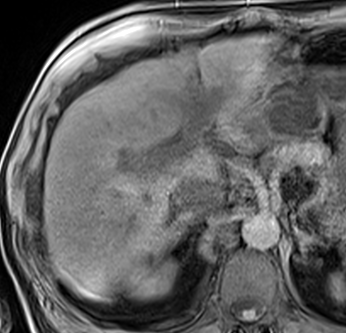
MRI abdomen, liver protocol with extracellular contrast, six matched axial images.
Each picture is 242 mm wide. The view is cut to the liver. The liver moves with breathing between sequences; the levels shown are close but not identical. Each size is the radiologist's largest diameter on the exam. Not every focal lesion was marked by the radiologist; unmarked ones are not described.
(1/6) Unenhanced T1 fat-sat.
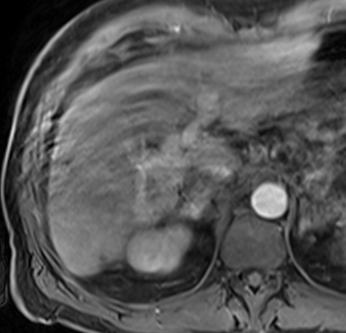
(2/6) Arterial phase T1 with fat suppression.
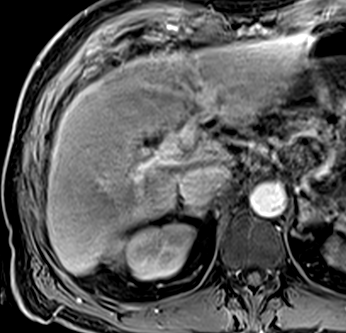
(3/6) Fat-suppressed T1, portal venous phase.
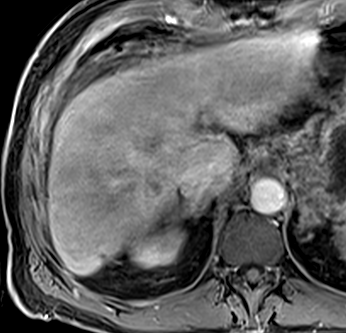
(4/6) Delayed phase T1 with fat suppression.
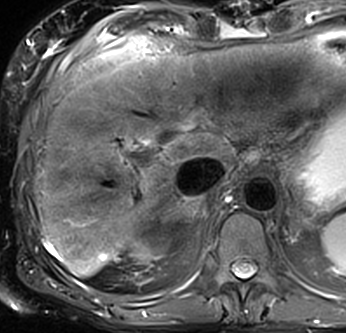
(5/6) T2 fat-sat.
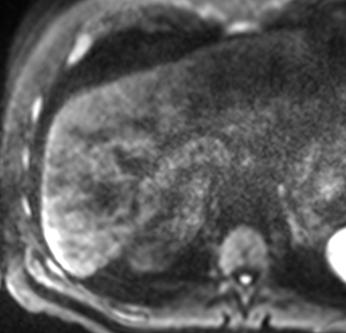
(6/6) DWI at high b-value, b800.
No HCC was found on this exam. The liver is cirrhotic.